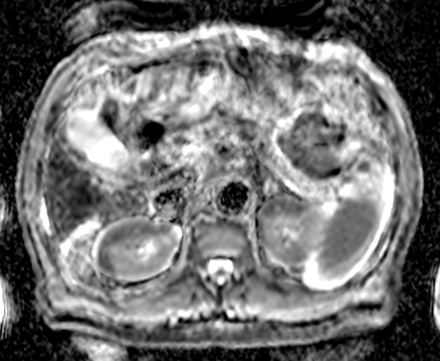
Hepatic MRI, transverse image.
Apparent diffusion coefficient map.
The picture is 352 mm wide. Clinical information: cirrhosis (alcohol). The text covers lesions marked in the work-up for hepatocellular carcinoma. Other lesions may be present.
- Findings: This image shows a lesion of 30 mm in segment 5. It has a lower ADC than the liver.
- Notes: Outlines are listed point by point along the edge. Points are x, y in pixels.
- Position: The outline of the lesion runs through (76, 186) (84, 186) (92, 194) (92, 208) (85, 215) (81, 216) (72, 215) (71, 205) (69, 203) (69, 196).